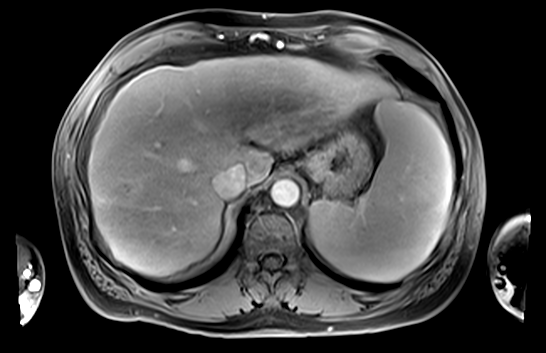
Liver MRI, axial slice.
T1 fat-sat after contrast, portal venous phase.
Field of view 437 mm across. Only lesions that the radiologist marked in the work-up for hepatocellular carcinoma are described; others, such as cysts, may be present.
FINDINGS: There is an 18 mm nodule in segment VII. It has nearly the same signal as the liver in the portal venous phase. The radiologist also recorded an enhancing capsule in the portal venous phase. Washout in the portal venous phase was recorded for this lesion and is subtle at most on this image. Nodule of 12 mm in segment IV. It is partly darker than the liver in the portal venous phase (subtle washout). The radiologist also recorded an enhancing capsule in the portal venous phase.
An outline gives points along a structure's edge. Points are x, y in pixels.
Outline of the nodule in segment VII: (130, 180) (137, 180) (142, 184) (142, 192) (140, 194) (125, 194) (123, 192) (123, 183). Outline of the nodule in segment IV: (182, 103) (188, 104) (189, 109) (187, 110) (183, 108) (181, 105).
IMPRESSION: Whole exam. The nodule in segment VII: LR-5, HCC by imaging. The nodule in segment IV: LR-5, HCC by imaging.